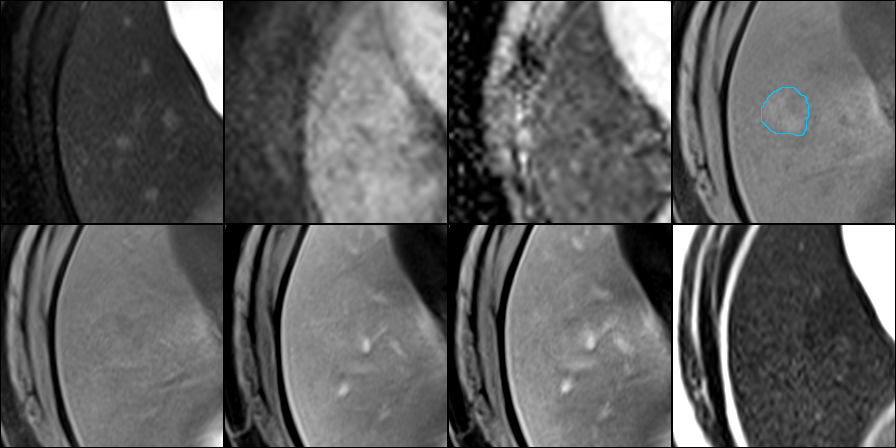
Hepatic MRI with extracellular contrast, a panel of eight enlarged axial views of the same region.
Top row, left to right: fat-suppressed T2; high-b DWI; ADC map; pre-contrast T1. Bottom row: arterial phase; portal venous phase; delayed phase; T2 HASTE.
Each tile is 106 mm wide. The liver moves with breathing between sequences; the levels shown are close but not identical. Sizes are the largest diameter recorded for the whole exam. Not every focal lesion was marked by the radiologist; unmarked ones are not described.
FINDINGS: A lesion of 24 mm in segment V is seen. It is mildly hyperintense on pre-contrast T1. It cannot be told from the liver on T2, on high b-value diffusion, on the ADC map, in the arterial phase, in the portal venous phase or in the delayed phase. There is no restricted diffusion.
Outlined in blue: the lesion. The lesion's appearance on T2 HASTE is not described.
IMPRESSION: Lesion of 24 mm in segment V. LR-3 (intermediate probability of malignancy). The radiologist's working diagnosis was a dysplastic nodule.